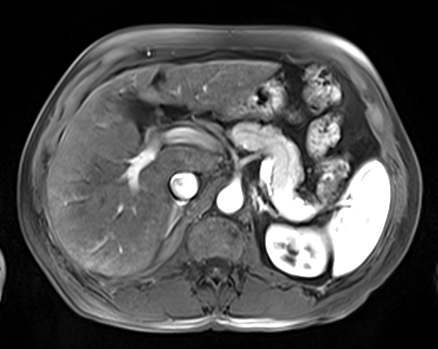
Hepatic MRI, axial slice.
T1 fat-sat after contrast, arterial phase.
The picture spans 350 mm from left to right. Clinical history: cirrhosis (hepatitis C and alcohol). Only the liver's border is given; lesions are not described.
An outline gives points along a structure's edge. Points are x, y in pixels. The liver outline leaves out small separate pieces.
Liver outline: (205, 62) (271, 62) (279, 66) (264, 78) (252, 81) (244, 91) (204, 111) (195, 111) (186, 101) (151, 103) (141, 98) (138, 93) (130, 91) (126, 95) (125, 106) (138, 129) (138, 143) (131, 152) (118, 160) (126, 169) (115, 180) (116, 186) (128, 185) (128, 193) (135, 196) (141, 171) (155, 166) (168, 151) (202, 151) (220, 158) (212, 167) (178, 168) (167, 176) (167, 189) (173, 200) (170, 202) (158, 246) (143, 266) (124, 273) (105, 273) (86, 266) (67, 249) (52, 217) (49, 197) (50, 168) (72, 118) (92, 94) (124, 72) (158, 65) (197, 65).